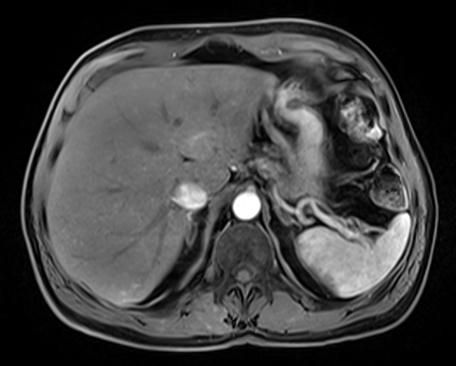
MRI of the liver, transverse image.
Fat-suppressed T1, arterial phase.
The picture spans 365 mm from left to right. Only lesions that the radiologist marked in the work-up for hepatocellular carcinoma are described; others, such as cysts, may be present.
- Impression: No hepatocellular carcinoma was diagnosed in this patient. Chronic liver disease without cirrhosis.
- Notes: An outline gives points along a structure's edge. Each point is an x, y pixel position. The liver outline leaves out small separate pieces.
The outline of the liver runs through 224,67 252,68 268,73 276,79 272,91 261,97 254,107 246,134 242,157 234,164 229,164 225,167 225,181 215,190 212,191 201,181 191,178 182,179 176,184 174,190 169,193 168,198 172,204 182,209 183,215 182,228 171,263 150,289 135,301 122,302 112,300 67,269 58,259 52,242 48,220 49,201 60,161 63,157 71,133 91,94 100,85 117,75 146,69.